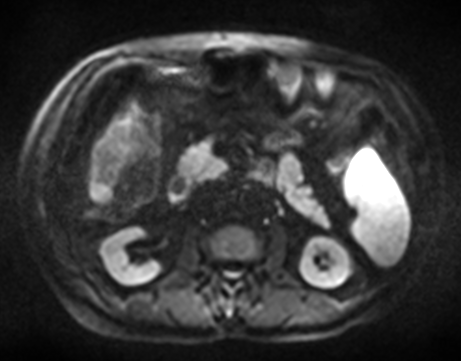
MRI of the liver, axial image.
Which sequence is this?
Diffusion-weighted, high b-value (b = 800).
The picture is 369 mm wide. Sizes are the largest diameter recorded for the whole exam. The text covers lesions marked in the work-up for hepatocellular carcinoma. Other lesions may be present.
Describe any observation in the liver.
This image shows a 23 mm lesion in segment 6. It is brighter than the liver on high b-value diffusion.
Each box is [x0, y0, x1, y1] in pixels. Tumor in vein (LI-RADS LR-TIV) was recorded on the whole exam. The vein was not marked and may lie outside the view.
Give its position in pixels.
Position of the lesion: [88, 184, 113, 203].
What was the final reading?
Recorded as hepatocellular carcinoma.